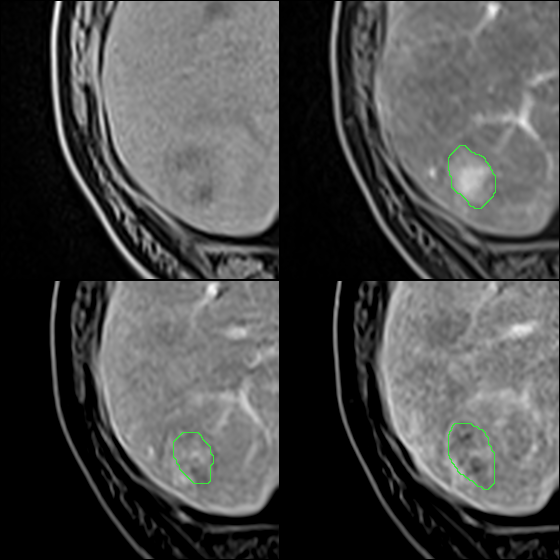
Hepatic MRI with an extracellular gadolinium agent, four enlarged views of one part of the liver in one picture.
Top row, left to right: pre-contrast T1; arterial phase. Bottom row: portal venous phase; delayed phase.
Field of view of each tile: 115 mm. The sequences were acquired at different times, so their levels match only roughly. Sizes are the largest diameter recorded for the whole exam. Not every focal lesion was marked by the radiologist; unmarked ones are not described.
This image shows a 3.0 cm segment VII mass. It is hyperenhancing in the arterial phase. It is about isointense to the liver in the portal venous phase. It is darker than the liver in the delayed phase (washout). An enhancing capsule was recorded for this lesion.
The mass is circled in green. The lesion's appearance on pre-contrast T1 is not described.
Major LI-RADS features recorded: arterial phase hyperenhancement, washout and an enhancing capsule. Also recorded: fat in the lesion. LI-RADS LR-5. Diagnosed as hepatocellular carcinoma on imaging.